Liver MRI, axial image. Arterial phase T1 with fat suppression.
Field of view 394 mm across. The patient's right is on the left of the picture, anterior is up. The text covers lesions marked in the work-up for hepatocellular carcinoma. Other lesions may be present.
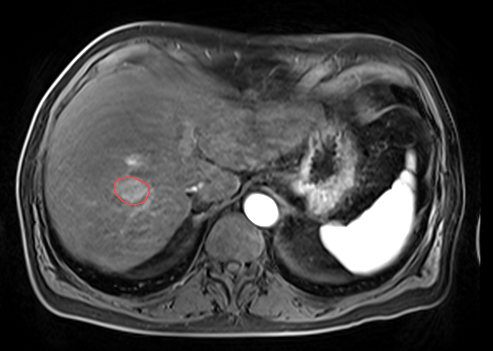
This image shows a 3.0 cm segment 7 lesion. It is hyperenhancing in the arterial phase.
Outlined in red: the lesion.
Reading of the full exam: LI-RADS category LR-5 (definitely HCC). Biopsy showed poorly differentiated hepatocellular carcinoma.